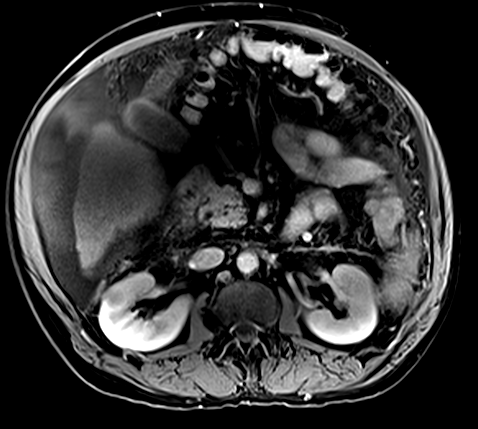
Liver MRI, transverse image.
Fat-suppressed T1, portal venous phase.
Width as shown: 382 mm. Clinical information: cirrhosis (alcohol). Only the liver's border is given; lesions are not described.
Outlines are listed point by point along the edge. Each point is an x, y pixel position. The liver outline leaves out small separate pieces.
The liver's border passes through 107,127 109,127 116,137 129,145 134,145 148,159 155,174 155,198 150,209 138,221 128,226 121,227 111,235 101,252 96,257 93,265 90,266 87,265 84,260 81,236 77,228 77,205 79,203 82,177 84,175 84,161 86,159 87,152 95,136.